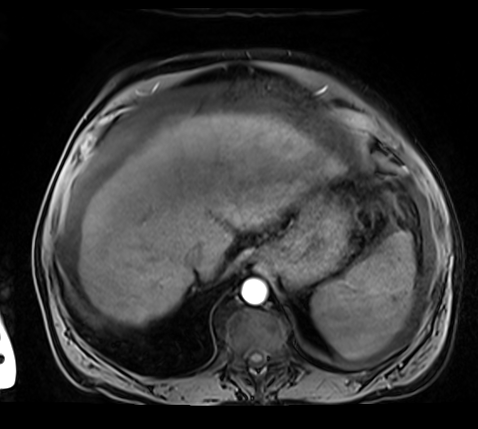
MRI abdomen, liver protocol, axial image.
T1 fat-sat after contrast, arterial phase.
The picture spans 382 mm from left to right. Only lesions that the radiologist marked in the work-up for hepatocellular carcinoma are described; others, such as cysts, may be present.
FINDINGS: This image shows a 15 mm segment 7 observation. It is about isointense to the liver in the arterial phase. Arterial phase hyperenhancement was recorded for this lesion but is not obvious on this image.
Summary: With all sequences, the radiologist's category is LI-RADS LR-5. Biopsy showed moderately differentiated hepatocellular carcinoma.